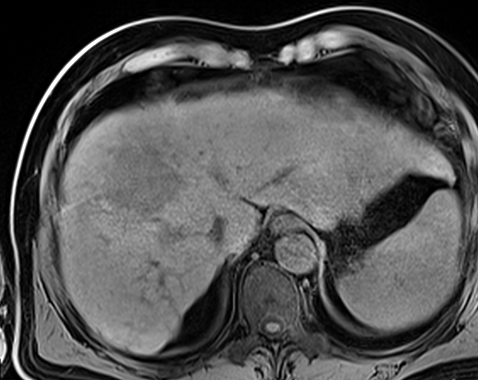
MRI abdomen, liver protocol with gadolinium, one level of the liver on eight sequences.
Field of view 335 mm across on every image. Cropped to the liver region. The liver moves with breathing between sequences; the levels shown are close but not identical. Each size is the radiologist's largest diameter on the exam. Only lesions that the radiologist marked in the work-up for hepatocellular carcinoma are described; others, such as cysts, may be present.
1. Pre-contrast T1 with fat suppression. A 70 mm lesion in segment 8 has low signal on pre-contrast T1.
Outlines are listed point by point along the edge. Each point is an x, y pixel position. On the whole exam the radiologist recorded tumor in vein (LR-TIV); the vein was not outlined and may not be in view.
The outline of the lesion runs through 140,147 151,147 159,160 176,174 178,180 178,189 174,195 159,207 149,210 138,210 118,202 106,186 116,159 125,152.
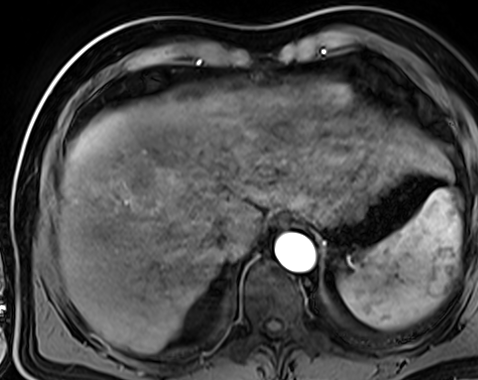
2. First of three arterial acquisitions.
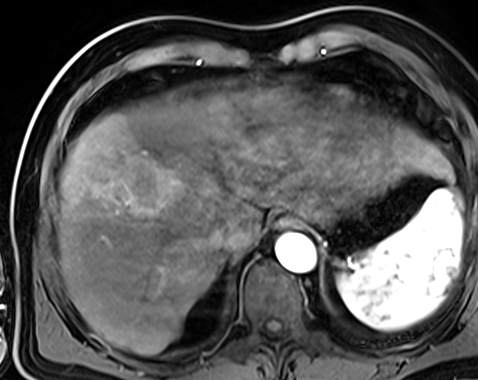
3. Second of three arterial acquisitions.
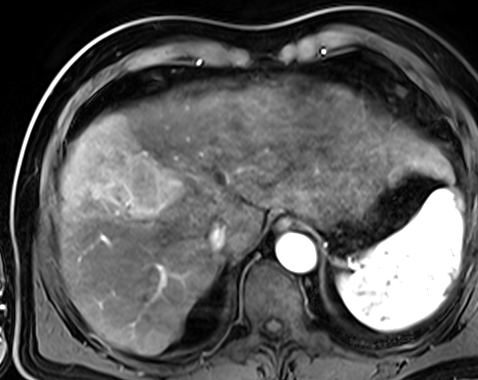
4. Arterial phase, third of three in one breath-hold. The lesion enhances more than the liver in the arterial phase. Outline of the lesion: 115,152 128,156 144,154 159,169 174,173 183,187 182,197 165,207 156,218 126,214 102,199 95,190 95,175 103,160.
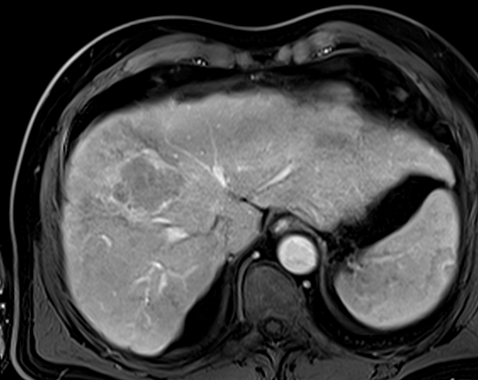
5. Fat-suppressed T1, portal venous phase. The lesion shows washout in the portal venous phase and has an enhancing capsule. The outline of the lesion runs through 143,150 154,152 165,164 175,167 186,183 175,199 154,214 138,217 128,214 113,197 113,183 123,161.
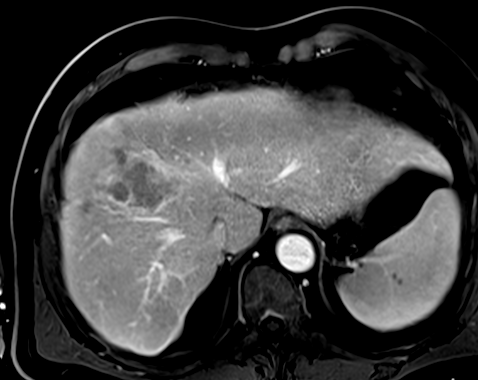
6. T1 fat-sat after contrast, delayed phase. The lesion is darker than the liver in the delayed phase (washout) and has an enhancing capsule. The outline of the lesion runs through 119,150 133,155 152,152 172,167 179,173 179,195 154,212 131,212 103,199 97,191 97,182 118,161.
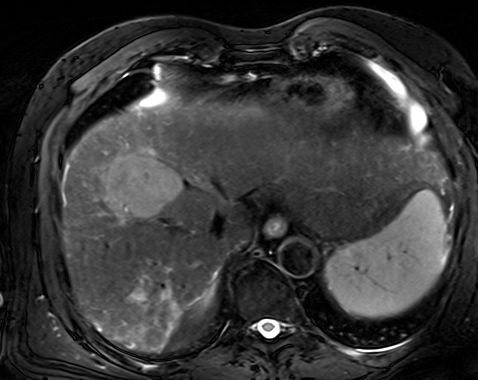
7. T2 with fat suppression. The lesion is slightly brighter than the liver on T2. The outline of the lesion runs through 123,159 158,161 176,173 180,182 179,191 150,216 129,217 116,214 105,200 106,171 113,164.
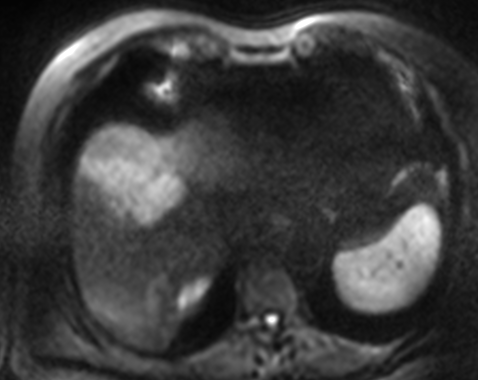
8. Diffusion-weighted, high b-value (b = 800). The lesion has high signal on high b-value diffusion. The outline of the lesion runs through 145,149 155,149 168,166 174,166 185,183 183,200 155,224 141,224 129,212 109,209 100,187 81,170 87,159 131,161.
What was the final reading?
70 mm segment 8 lesion. Also recorded: mosaic architecture, blood products in the lesion and necrosis. Recorded as hepatocellular carcinoma.